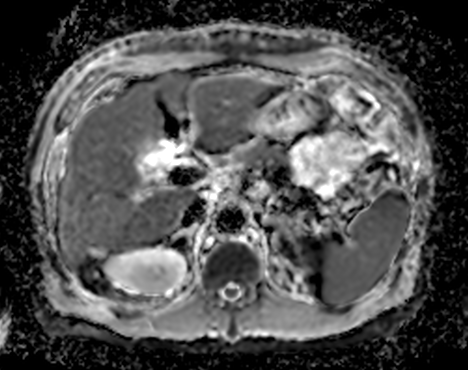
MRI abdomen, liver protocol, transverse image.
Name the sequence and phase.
Apparent diffusion coefficient map.
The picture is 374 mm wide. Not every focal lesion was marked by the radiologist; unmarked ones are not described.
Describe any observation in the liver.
16 mm observation in segment III. It can be seen on the ADC map.
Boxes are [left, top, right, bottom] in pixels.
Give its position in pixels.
Position of the observation: [204, 113, 218, 133].